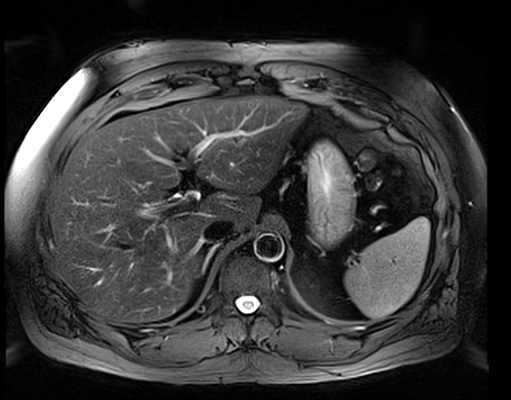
Liver MRI, transverse image.
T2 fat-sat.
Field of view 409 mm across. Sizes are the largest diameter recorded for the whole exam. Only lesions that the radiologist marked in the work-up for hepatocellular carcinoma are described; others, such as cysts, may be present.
- Impression: No hepatocellular carcinoma was diagnosed in this patient. Chronic liver disease without cirrhosis.
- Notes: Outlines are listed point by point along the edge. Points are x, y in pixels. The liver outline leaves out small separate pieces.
The liver's border passes through (244, 96) (273, 96) (290, 99) (300, 102) (306, 107) (306, 119) (286, 134) (275, 175) (264, 186) (250, 193) (249, 198) (259, 205) (253, 219) (246, 226) (239, 229) (236, 229) (234, 224) (228, 220) (220, 220) (211, 223) (202, 232) (202, 243) (192, 261) (194, 270) (188, 295) (169, 314) (125, 317) (103, 311) (84, 300) (79, 290) (72, 286) (59, 270) (53, 225) (53, 198) (64, 179) (65, 170) (75, 149) (95, 132) (129, 116) (164, 112) (208, 99) (233, 99).